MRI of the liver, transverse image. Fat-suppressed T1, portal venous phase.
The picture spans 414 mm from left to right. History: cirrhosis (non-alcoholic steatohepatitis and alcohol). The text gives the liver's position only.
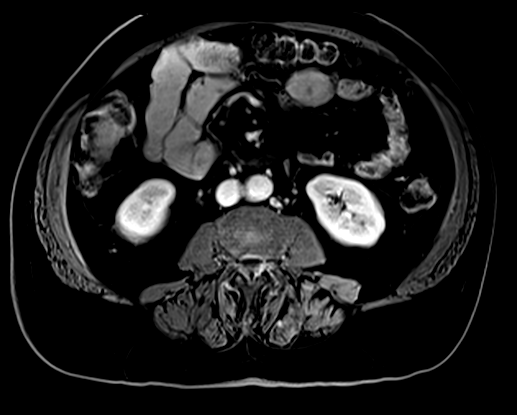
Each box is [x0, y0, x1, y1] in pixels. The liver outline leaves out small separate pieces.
Bounding box of the liver: [99, 125, 119, 158].